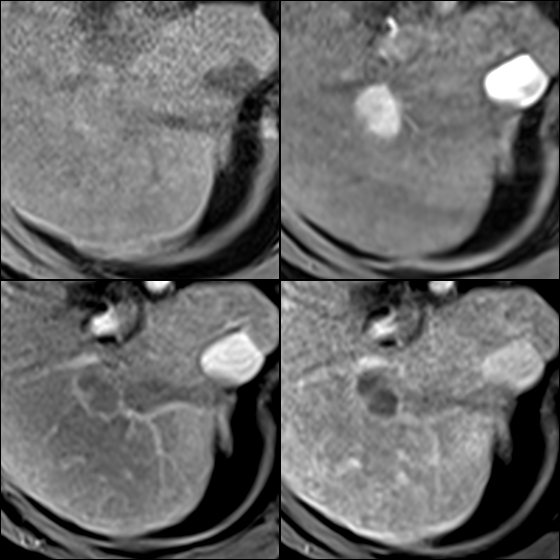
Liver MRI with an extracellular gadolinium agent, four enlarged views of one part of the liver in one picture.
Tiles from left to right. Upper row: pre-contrast T1; arterial phase. Lower row: portal venous phase; delayed phase.
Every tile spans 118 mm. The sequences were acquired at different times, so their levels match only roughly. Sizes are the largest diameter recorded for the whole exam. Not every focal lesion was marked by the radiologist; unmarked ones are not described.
- Findings: This image shows a 2.9 cm segment 7 observation. It enhances more than the liver in the arterial phase. It washes out in the portal venous phase and is bordered by an enhancing capsule. It washes out in the delayed phase. It has no correlate on pre-contrast T1.
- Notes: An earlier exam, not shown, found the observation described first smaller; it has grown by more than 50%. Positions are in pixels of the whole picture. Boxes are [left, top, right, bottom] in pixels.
- Position: Position of the observation on the portal venous phase tile: [72, 367, 121, 416].
- Impression: 2.9 cm segment 7 observation. Major features: arterial phase hyperenhancement, washout, an enhancing capsule and threshold growth. LR-5, definitely HCC. HCC by imaging criteria.